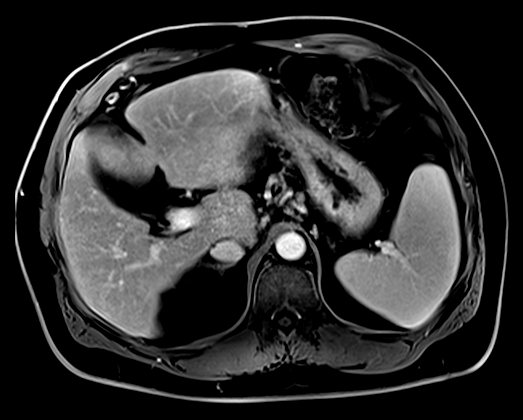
MRI of the liver, transverse image.
Fat-suppressed T1, delayed phase.
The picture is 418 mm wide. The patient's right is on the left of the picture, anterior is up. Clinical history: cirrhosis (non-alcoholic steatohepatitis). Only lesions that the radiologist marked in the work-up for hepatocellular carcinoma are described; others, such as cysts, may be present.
This image shows a lesion of 3.2 cm in segment 4. It is about isointense to the liver in the delayed phase. This slice passes off its center. The radiologist also recorded an enhancing capsule in the delayed phase. Washout in the delayed phase was recorded for this lesion and is subtle at most on this image.
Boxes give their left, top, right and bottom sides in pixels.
Bounding box of the lesion: left=105, top=149, right=124, bottom=167. With all sequences, the radiologist's category is LR-5, definitely HCC. HCC by imaging criteria.